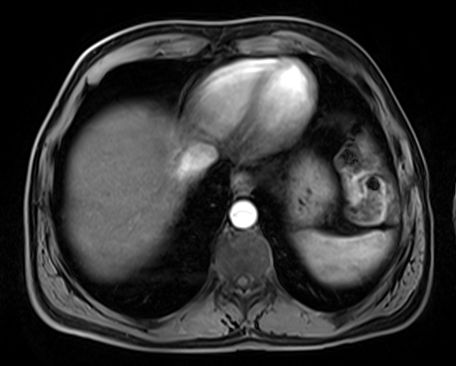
Hepatic MRI, axial slice.
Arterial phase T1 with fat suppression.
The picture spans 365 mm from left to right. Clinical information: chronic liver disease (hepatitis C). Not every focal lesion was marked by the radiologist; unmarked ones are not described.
This patient had no HCC.
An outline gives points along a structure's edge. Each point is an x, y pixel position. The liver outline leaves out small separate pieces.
The liver's border passes through 137,100 144,100 161,106 171,114 193,138 177,158 173,167 173,172 177,179 193,180 193,188 187,203 169,232 142,261 130,269 126,274 119,277 97,277 86,271 78,260 73,237 71,235 67,202 67,174 69,171 69,165 78,141 84,132 96,120 114,107 126,102.